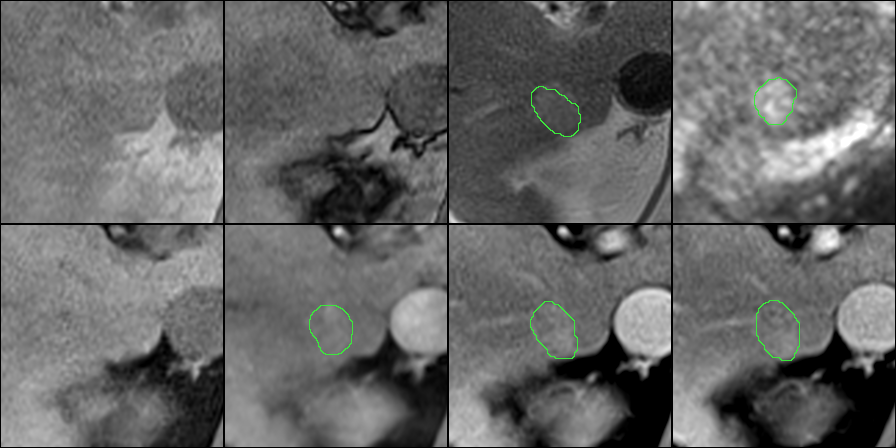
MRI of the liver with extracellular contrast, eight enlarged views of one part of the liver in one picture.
Top row, left to right: in-phase T1; opposed-phase T1; T2 with incomplete fat suppression; high-b DWI. Bottom row: pre-contrast T1; arterial phase; portal venous phase; delayed phase.
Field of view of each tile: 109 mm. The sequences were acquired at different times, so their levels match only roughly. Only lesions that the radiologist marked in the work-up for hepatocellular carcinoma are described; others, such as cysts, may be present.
- Findings: There is a 32 mm mass in segment 6. It is slightly brighter than the liver on T2. It is hyperintense on high b-value diffusion. It shows arterial phase hyperenhancement. It does not wash out in the portal venous phase and has a non-enhancing capsule. It is about isointense to the liver in the delayed phase. It is not visible on pre-contrast T1. The radiologist also recorded an enhancing capsule in the delayed phase. Washout in the delayed phase was recorded for this lesion and is subtle at most on these views.
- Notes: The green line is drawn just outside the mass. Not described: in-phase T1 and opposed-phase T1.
- Impression: Mass of 32 mm in segment 6. Major LI-RADS features recorded: arterial phase hyperenhancement, washout and an enhancing capsule. LI-RADS LR-5. HCC by imaging criteria.